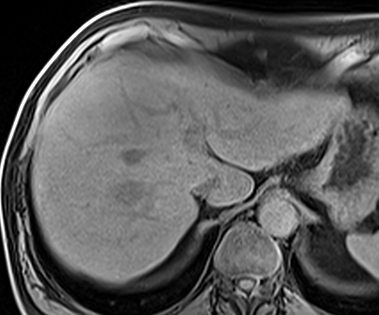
MRI of the liver with an extracellular gadolinium agent, eight matched axial images.
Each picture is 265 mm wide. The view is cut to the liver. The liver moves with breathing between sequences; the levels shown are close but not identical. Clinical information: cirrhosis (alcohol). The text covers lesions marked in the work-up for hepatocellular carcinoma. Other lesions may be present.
1. Unenhanced T1 fat-sat. A mass of 30 mm in segment 7 is hypointense on pre-contrast T1.
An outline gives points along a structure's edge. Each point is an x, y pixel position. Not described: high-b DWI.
The outline of the mass runs through 123,178 137,178 145,184 145,188 148,192 148,202 144,204 141,209 135,209 126,200 119,196 119,182.
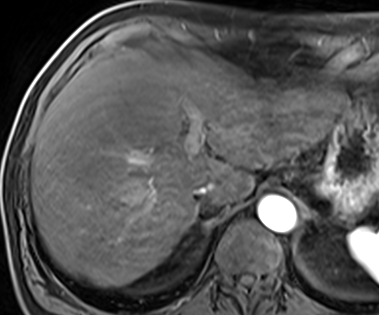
2. Arterial phase, first of three in one breath-hold. The mass shows arterial phase hyperenhancement. Outline of the mass: 132,181 145,191 144,200 135,207 127,206 122,201 122,196 127,191 129,183.
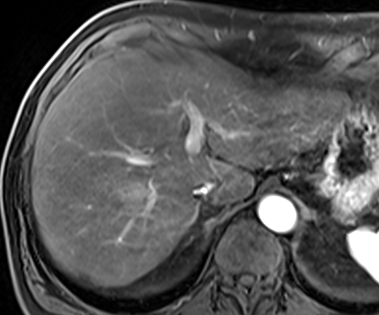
3. Arterial phase, second of three in one breath-hold. The mass enhances more than the liver in the arterial phase. Outline of the mass: 132,181 145,191 144,200 135,207 127,206 122,201 122,196 127,191 129,183.
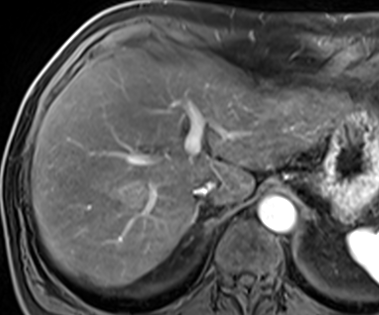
4. Arterial phase, third of three in one breath-hold. The mass shows arterial phase hyperenhancement. The outline of the mass runs through 132,181 145,191 144,200 135,207 127,206 122,201 122,196 127,191 129,183.
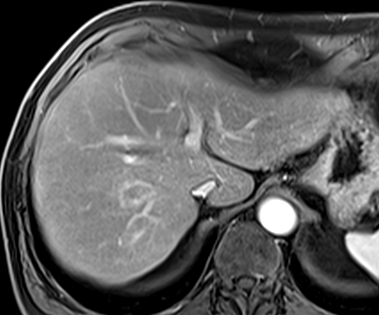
5. Fat-suppressed T1, portal venous phase. The mass has nearly the same signal as the liver in the portal venous phase. The outline of the mass runs through 130,184 143,191 143,204 135,210 126,210 121,206 121,198 126,191 126,186.
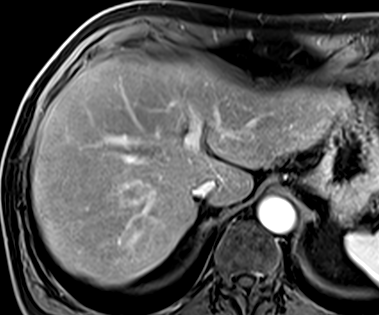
6. T1 fat-sat after contrast, delayed phase. The mass has nearly the same signal as the liver in the delayed phase and is bordered by an enhancing capsule. Outline of the mass: 130,182 143,190 143,202 137,208 125,208 121,204 121,197 126,190 126,185.
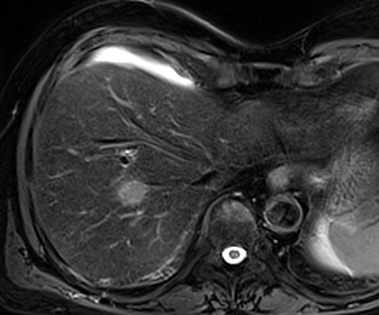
7. Fat-suppressed T2. The mass is hyperintense on T2. Outline of the mass: 123,179 139,179 148,185 149,188 146,197 141,204 137,206 123,206 116,199 116,186 119,181.
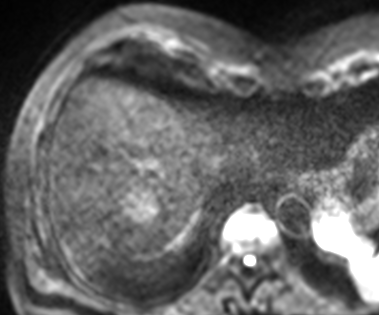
8. Diffusion-weighted, high b-value (b = 800 s/mm²).
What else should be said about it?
The radiologist also recorded washout, which is at most subtle on these images. These views pass off its widest part.
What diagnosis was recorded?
30 mm segment 7 mass. Major features: arterial phase hyperenhancement, washout and an enhancing capsule. LR-5 (definitely HCC). Biopsy: poorly differentiated hepatocellular carcinoma.